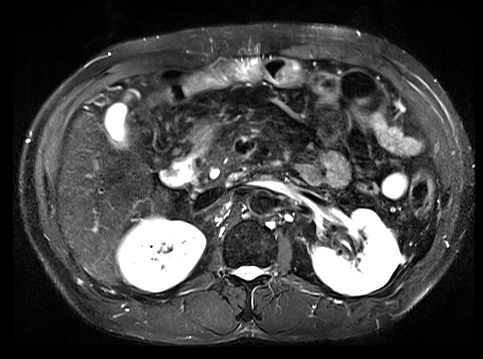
MRI abdomen, liver protocol, axial image.
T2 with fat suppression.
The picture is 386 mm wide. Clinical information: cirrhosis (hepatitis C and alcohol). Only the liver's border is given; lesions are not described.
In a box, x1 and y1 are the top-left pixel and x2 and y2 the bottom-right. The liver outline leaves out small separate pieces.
Bounding box of the liver: x1=64 y1=115 x2=169 y2=279.